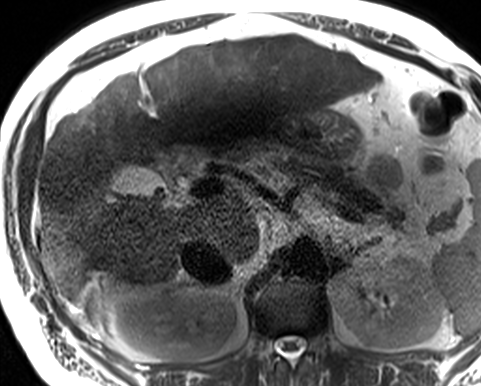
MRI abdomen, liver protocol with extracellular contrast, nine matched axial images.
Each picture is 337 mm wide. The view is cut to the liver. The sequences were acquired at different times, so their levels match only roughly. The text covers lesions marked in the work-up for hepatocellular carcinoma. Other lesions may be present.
Image 1: T2 HASTE.
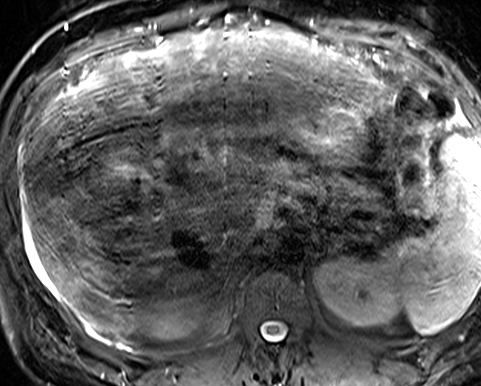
Image 2: T2 fat-sat.
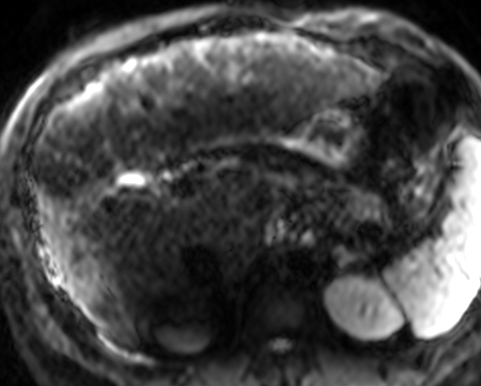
Image 3: Diffusion-weighted, low b-value (b = 50).
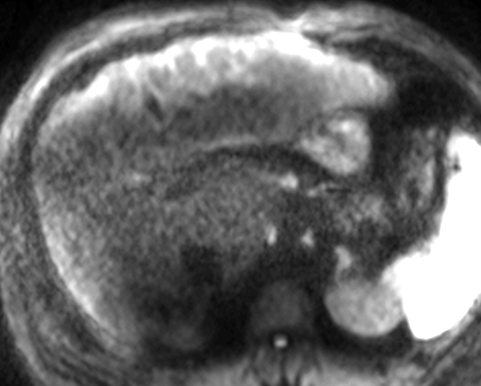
Image 4: DWI at high b-value (b = 600).
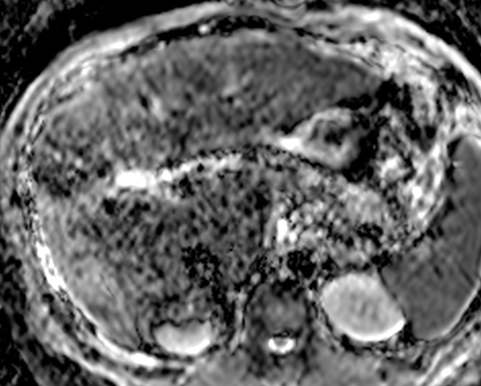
Image 5: Apparent diffusion coefficient map.
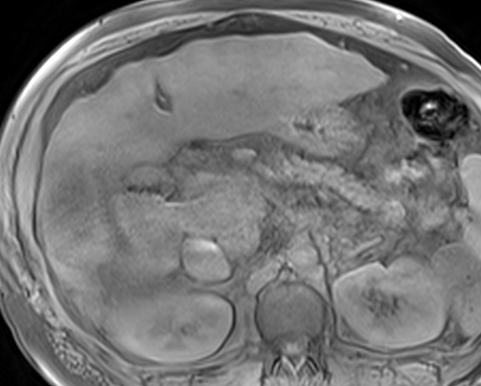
Image 6: Fat-suppressed T1 before contrast.
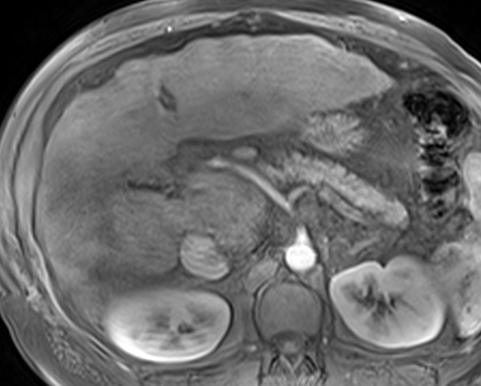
Image 7: T1 fat-sat after contrast, arterial phase.
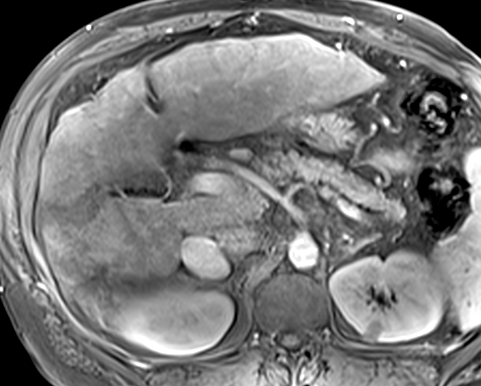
Image 8: Fat-suppressed T1, portal venous phase.
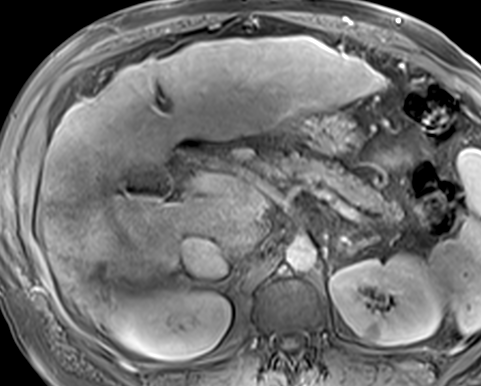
Image 9: T1 fat-sat after contrast, delayed phase.
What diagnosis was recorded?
No hepatocellular carcinoma was diagnosed in this patient. Background: cirrhosis.